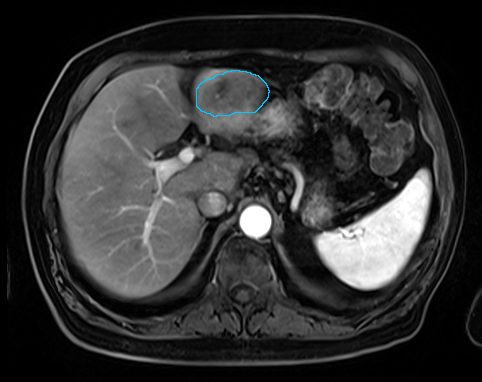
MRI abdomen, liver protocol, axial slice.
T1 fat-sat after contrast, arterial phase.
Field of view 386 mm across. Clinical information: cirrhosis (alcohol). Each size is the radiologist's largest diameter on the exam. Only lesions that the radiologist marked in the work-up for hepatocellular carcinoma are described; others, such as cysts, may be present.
A 6.2 cm mass in segments 2 and 3 is seen. It is darker than the liver in the arterial phase. Arterial phase hyperenhancement was recorded for this lesion but is not obvious on this image.
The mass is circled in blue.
Reading of the full exam: LR-5 (definitely HCC). HCC by imaging criteria.